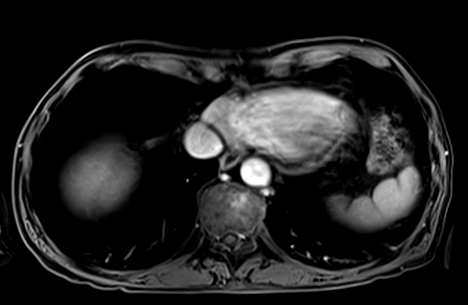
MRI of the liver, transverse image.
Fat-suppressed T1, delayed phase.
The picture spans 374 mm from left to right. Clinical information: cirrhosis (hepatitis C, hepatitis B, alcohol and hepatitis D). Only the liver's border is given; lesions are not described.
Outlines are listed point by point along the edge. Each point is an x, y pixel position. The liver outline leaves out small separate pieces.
Liver outline: (113, 136) (123, 139) (132, 148) (135, 160) (135, 184) (129, 197) (116, 212) (106, 217) (86, 217) (72, 206) (63, 194) (63, 166) (66, 160) (84, 145) (95, 139) (111, 138).